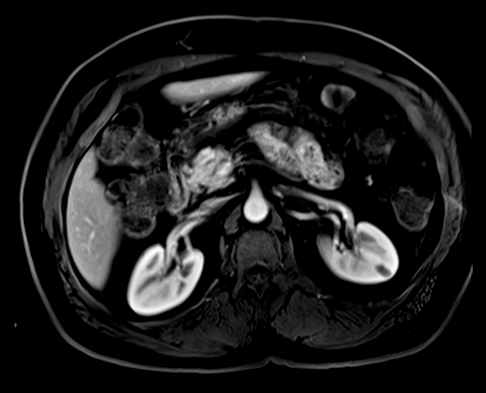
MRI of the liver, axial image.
Fat-suppressed T1, portal venous phase.
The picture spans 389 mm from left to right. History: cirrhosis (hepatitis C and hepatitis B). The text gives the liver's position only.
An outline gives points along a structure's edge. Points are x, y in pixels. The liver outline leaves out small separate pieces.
The outline of the liver runs through (90, 152) (91, 167) (89, 169) (88, 180) (96, 185) (100, 201) (110, 214) (111, 218) (117, 224) (122, 226) (116, 246) (105, 268) (100, 285) (96, 285) (81, 269) (75, 258) (74, 251) (72, 249) (71, 236) (69, 234) (69, 201) (71, 199) (72, 186) (81, 165). A separate part of the liver in this plane: (250, 73) (255, 74) (236, 82) (226, 89) (215, 91) (208, 95) (196, 95) (194, 97) (186, 98) (183, 101) (167, 90) (167, 86) (170, 84) (197, 83) (200, 81) (210, 81) (218, 78) (233, 77).